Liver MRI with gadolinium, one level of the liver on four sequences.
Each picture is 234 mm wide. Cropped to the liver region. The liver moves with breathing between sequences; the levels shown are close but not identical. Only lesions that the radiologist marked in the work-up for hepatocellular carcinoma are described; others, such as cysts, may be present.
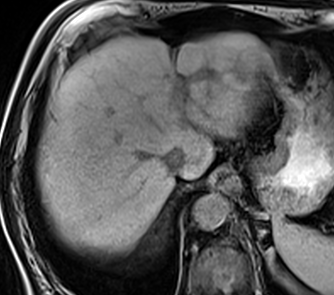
(1/4) Unenhanced T1 fat-sat.
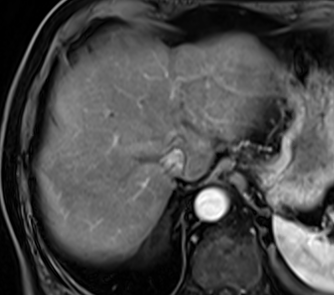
(2/4) Fat-suppressed T1, arterial phase.
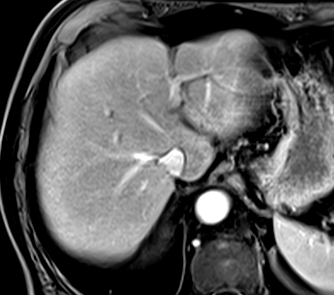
(3/4) T1 fat-sat after contrast, portal venous phase.
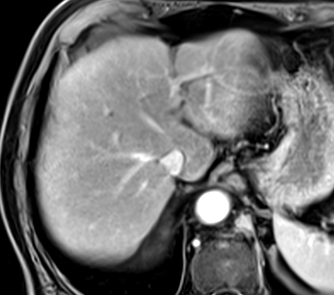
(4/4) Fat-suppressed T1, delayed phase.
Summary: This patient had no HCC. Known cirrhosis.